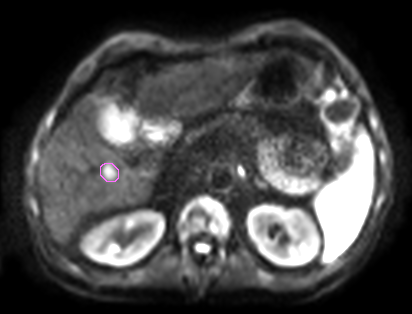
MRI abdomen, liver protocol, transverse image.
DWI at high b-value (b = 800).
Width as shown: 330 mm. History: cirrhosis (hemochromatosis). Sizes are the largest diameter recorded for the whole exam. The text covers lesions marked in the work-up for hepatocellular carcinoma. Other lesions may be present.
There is a 15 mm segment 5 lesion. It has high signal on high b-value diffusion.
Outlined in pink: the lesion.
Reading of the full exam: LI-RADS LR-4. Biopsy: moderately differentiated hepatocellular carcinoma.